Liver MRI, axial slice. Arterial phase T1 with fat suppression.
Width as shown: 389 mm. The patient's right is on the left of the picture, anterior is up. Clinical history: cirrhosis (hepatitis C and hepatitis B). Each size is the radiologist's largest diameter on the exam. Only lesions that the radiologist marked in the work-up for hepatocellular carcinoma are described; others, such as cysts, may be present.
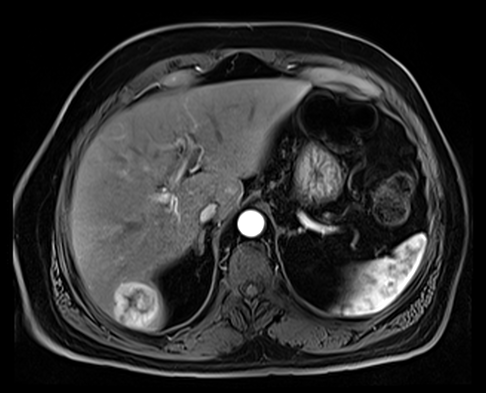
Reading: There is a lesion of 5.0 cm in segments 6 and 7. It shows arterial phase hyperenhancement. 1.4 cm segment 1 lesion. It shows arterial phase hyperenhancement.
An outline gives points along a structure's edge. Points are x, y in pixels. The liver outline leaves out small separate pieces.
Outline of the lesion in segments 6 and 7: 130,282 145,283 153,289 157,295 156,316 145,328 133,328 128,324 121,322 114,316 114,292 120,283. Outline of the lesion in segment 1: 233,184 238,192 236,195 227,195 225,187.
Conclusion: Whole exam. The lesion in segments 6 and 7: LR-5, HCC by imaging. The lesion in segment 1: LR-5, HCC by imaging.
The liver's border passes through 257,83 307,83 307,85 284,108 270,125 266,133 260,159 255,168 249,174 239,175 236,177 241,186 241,193 236,202 225,213 221,214 221,202 218,199 206,199 196,209 196,235 180,251 156,267 154,271 154,286 159,293 160,302 162,304 162,324 157,328 141,330 117,321 96,300 87,288 86,280 81,270 80,259 78,257 77,244 75,242 75,226 77,224 78,201 80,199 81,184 83,182 87,160 96,138 114,117 131,105 139,104 169,93 193,92 195,90 215,86 240,86 243,84.